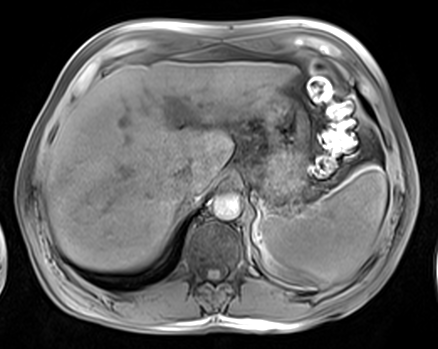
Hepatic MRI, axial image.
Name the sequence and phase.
Fat-suppressed T1 before contrast.
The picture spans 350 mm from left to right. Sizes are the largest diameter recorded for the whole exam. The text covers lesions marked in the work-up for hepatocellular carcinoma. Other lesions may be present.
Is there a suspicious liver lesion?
This image shows a lesion of 32 mm in segment 7. It is about isointense to the liver on pre-contrast T1. This slice passes off its center.
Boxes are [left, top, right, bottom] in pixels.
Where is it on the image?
Bounding box of the lesion: [163, 180, 194, 200].
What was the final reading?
On the whole exam it was read as LI-RADS category LR-5 (definitely HCC). Biopsy: moderately differentiated hepatocellular carcinoma.